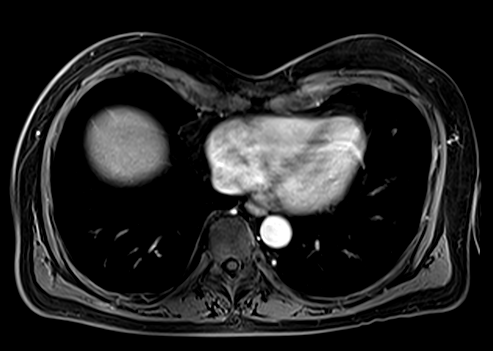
Hepatic MRI, fat-suppressed T1, delayed phase, seven axial slices through the liver from superior to inferior.
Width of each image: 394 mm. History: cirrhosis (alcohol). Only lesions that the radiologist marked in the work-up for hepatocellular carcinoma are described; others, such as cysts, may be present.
(1/7)
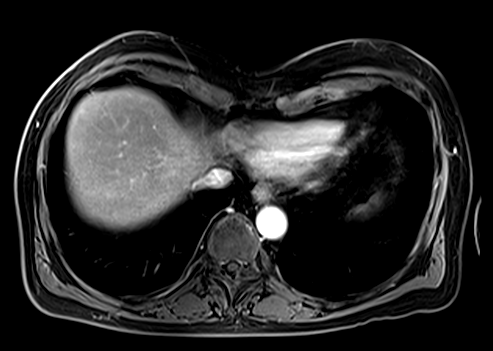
(2/7)
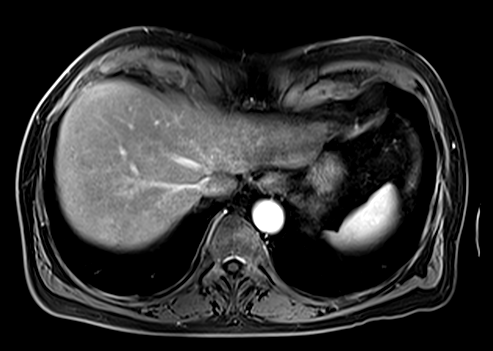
(3/7) An observation of 3.0 cm in segment VII is about isointense to the liver in the delayed phase.
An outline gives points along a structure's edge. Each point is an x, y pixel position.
Outline of the observation: (120, 180) (133, 180) (135, 182) (145, 182) (148, 184) (148, 187) (140, 196) (138, 203) (130, 204) (116, 193) (116, 184).
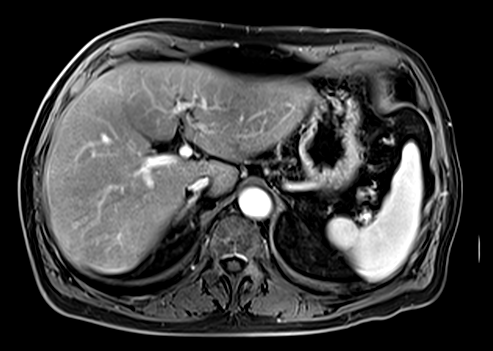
(4/7)
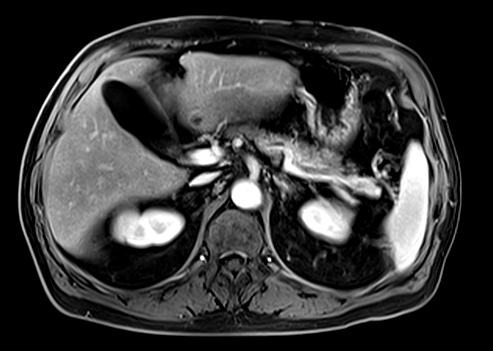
(5/7)
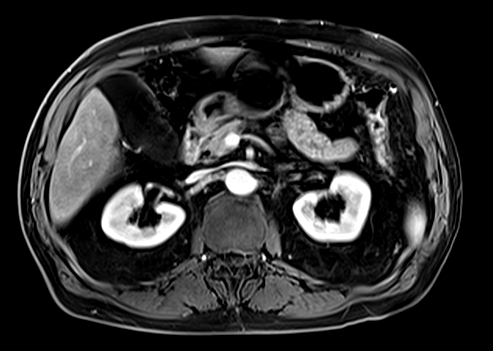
(6/7)
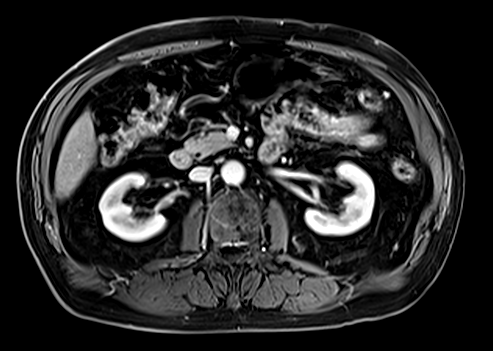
(7/7)
Marked on the whole exam (one): 3.0 cm segment VII observation, LR-5, biopsy-proven HCC. Single tumor, early stage by the Barcelona criteria. Background liver as recorded for the exam: no cirrhotic distortion.